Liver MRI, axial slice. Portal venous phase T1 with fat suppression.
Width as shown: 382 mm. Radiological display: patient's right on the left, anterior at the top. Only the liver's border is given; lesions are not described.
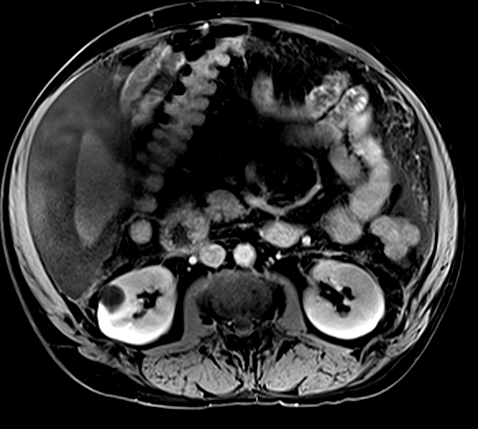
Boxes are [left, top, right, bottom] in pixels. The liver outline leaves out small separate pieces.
Bounding box of the liver: [79, 137, 117, 240].